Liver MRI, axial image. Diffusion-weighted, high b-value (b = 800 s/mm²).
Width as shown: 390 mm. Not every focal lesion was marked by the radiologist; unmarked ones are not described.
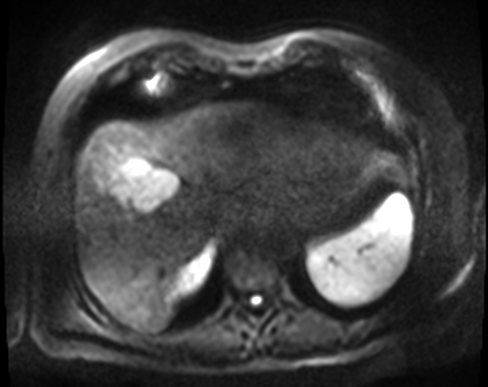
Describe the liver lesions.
There is a 7.0 cm mass in segment 8. It is hyperintense on high b-value diffusion. It is cut away from its widest part here.
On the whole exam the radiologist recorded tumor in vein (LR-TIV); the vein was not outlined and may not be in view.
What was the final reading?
Recorded diagnosis: HCC.